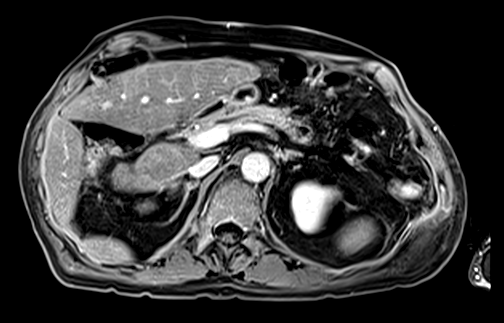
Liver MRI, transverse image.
Delayed phase T1 with fat suppression.
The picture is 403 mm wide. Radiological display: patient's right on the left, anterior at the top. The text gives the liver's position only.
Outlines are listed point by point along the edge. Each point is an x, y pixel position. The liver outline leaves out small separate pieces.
The liver's border passes through 172,58 248,61 256,65 256,79 251,84 223,96 217,102 199,112 180,118 164,131 129,131 116,124 89,120 77,121 86,135 86,166 83,175 80,207 73,219 72,228 80,233 95,234 101,238 111,239 135,250 139,254 137,262 133,265 115,264 84,251 50,214 39,179 42,137 57,109 98,81 129,66 156,63. A separate part of the liver in this plane: 169,143 179,143 185,148 190,148 190,150 198,156 195,166 192,169 164,182 150,193 121,192 111,185 111,174 113,172 114,161 137,159 142,157 152,146 167,145.